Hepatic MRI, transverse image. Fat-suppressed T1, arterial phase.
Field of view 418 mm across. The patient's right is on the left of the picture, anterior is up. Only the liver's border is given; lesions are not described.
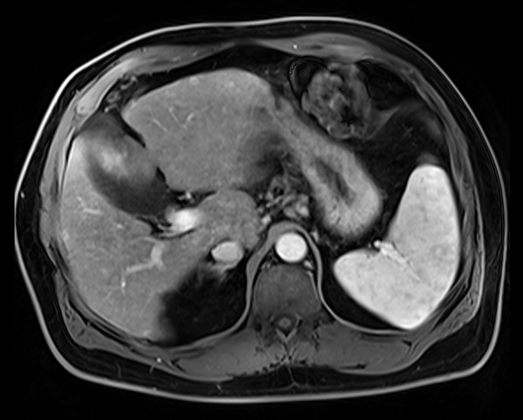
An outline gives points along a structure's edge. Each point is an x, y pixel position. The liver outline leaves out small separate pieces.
The outline of the liver runs through 222,74 247,76 260,85 263,93 263,104 256,117 253,144 246,151 249,175 230,186 234,193 247,197 252,204 251,232 246,236 228,229 205,244 176,278 154,290 153,325 140,328 99,308 90,299 80,280 63,217 75,148 83,138 95,142 109,142 119,137 141,149 148,163 148,171 142,177 130,176 87,152 84,157 87,183 102,202 143,223 148,236 192,238 200,230 208,205 218,191 213,186 185,187 173,184 168,179 165,167 152,161 149,153 151,141 144,130 131,120 129,111 166,90.